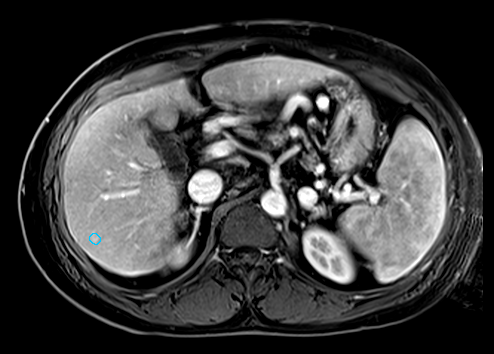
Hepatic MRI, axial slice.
Fat-suppressed T1, portal venous phase.
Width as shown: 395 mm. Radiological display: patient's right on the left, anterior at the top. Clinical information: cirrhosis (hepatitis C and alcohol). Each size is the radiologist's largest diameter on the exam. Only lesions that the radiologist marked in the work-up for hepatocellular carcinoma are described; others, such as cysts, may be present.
FINDINGS: This image shows a 6 mm lesion in segment 6. It remains hyperintense to the liver in the portal venous phase without washout and shows no capsule.
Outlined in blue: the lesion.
Summary: Reading of the full exam: LI-RADS LR-4. The radiologist's working diagnosis was a dysplastic nodule.